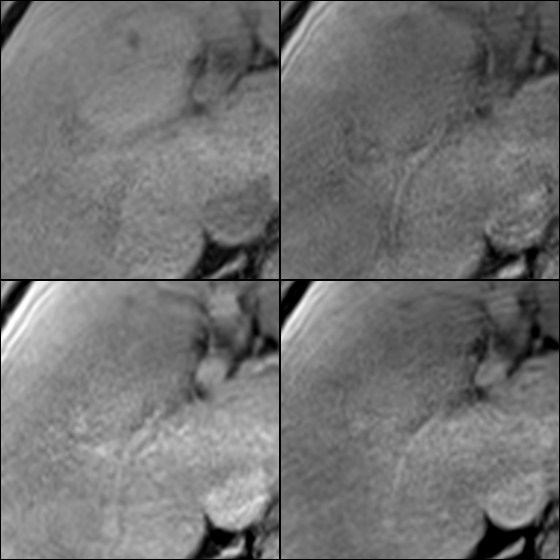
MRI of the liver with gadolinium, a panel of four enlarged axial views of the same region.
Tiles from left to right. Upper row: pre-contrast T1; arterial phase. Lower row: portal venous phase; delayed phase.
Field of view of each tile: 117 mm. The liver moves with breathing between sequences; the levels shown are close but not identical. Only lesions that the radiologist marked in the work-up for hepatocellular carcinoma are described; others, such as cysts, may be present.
{"impression": "No hepatocellular carcinoma was diagnosed in this patient. Background: cirrhosis."}